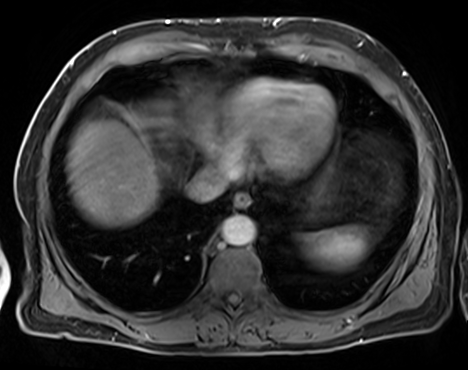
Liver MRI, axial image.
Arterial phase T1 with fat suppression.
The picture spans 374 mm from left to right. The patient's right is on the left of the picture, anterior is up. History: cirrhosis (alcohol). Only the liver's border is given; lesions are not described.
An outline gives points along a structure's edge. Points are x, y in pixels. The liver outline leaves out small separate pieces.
Liver outline: (97, 119) (109, 119) (125, 124) (148, 154) (175, 153) (174, 163) (165, 187) (155, 207) (149, 214) (128, 226) (118, 227) (106, 225) (92, 218) (81, 207) (72, 189) (70, 178) (70, 155) (72, 149) (82, 130) (90, 122).